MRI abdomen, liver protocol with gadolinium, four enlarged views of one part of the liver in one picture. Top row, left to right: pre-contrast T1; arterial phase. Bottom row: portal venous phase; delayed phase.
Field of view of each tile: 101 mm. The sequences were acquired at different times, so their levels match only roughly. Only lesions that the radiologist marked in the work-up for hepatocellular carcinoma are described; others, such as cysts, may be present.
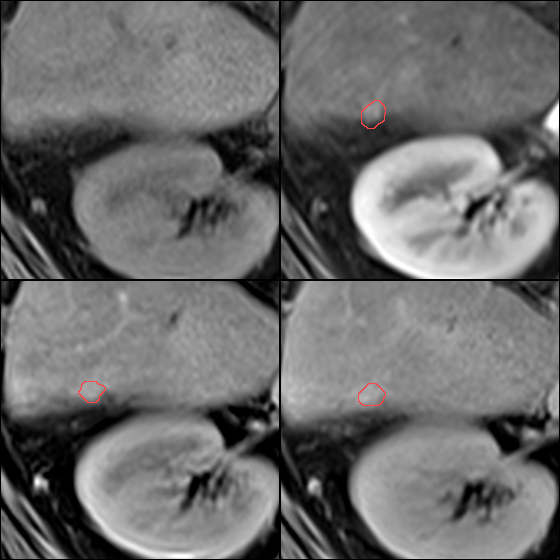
Description: There is a lesion of 10 mm in segment 6. It is brighter than the liver in the arterial phase. It remains hyperintense to the liver in the portal venous phase without washout and has no enhancing capsule. It stays brighter than the liver in the delayed phase (no washout). It has no correlate on pre-contrast T1.
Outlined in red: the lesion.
Impression: Lesion of 10 mm in segment 6. LR-2, probably benign. Final label: hemangioma.